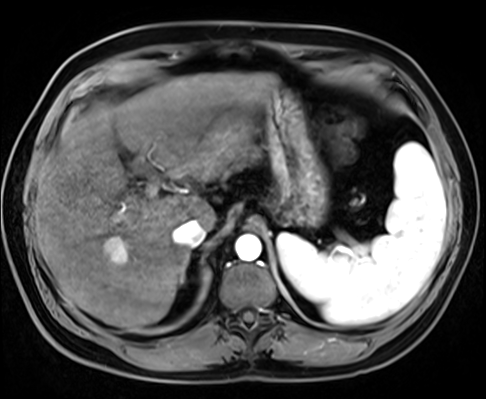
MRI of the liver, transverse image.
T1 fat-sat after contrast, arterial phase.
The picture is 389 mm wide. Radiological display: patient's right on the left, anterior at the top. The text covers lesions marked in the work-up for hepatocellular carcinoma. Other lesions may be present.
There is a 29 mm lesion in segment VII. It is hyperenhancing in the arterial phase.
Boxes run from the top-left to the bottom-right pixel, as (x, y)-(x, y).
Bounding box of the lesion: (105, 237)-(127, 263). With all sequences, the radiologist's category is LR-5, definitely HCC. HCC by imaging criteria.